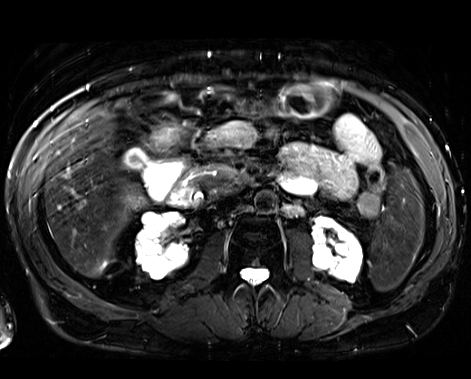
Liver MRI, axial slice.
T2 with fat suppression.
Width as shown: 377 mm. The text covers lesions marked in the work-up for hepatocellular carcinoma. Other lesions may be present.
Summary: This patient had no HCC. No cirrhosis was recorded.